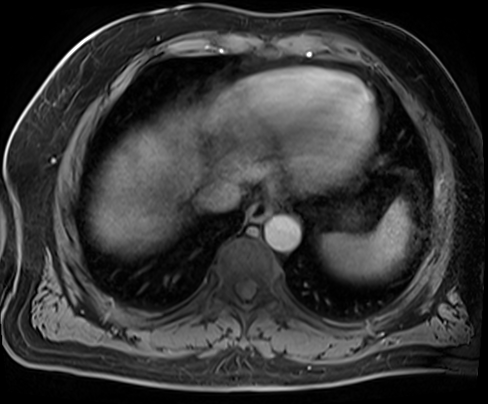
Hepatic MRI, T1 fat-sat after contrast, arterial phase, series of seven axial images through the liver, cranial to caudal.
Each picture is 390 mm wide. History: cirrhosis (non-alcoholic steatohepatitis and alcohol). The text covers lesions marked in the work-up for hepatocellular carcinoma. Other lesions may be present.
Image 1 of 7
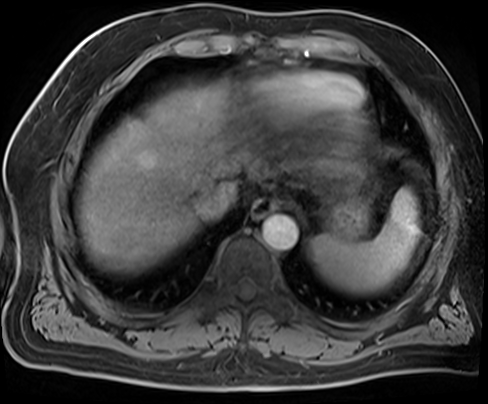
Image 2 of 7: An observation of 15 mm in segment VIII is hyperenhancing in the arterial phase.
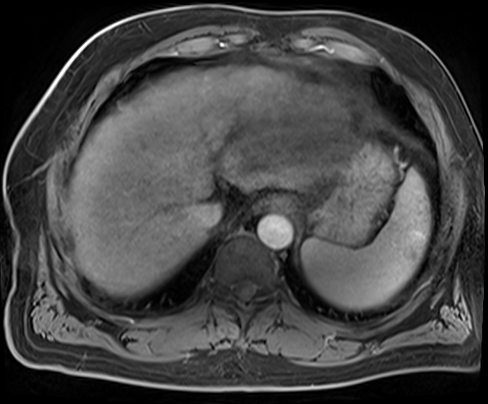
Image 3 of 7
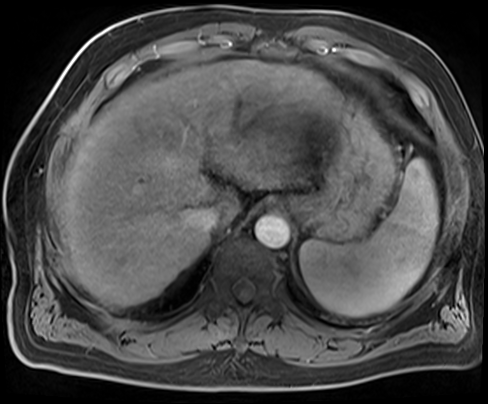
Image 4 of 7
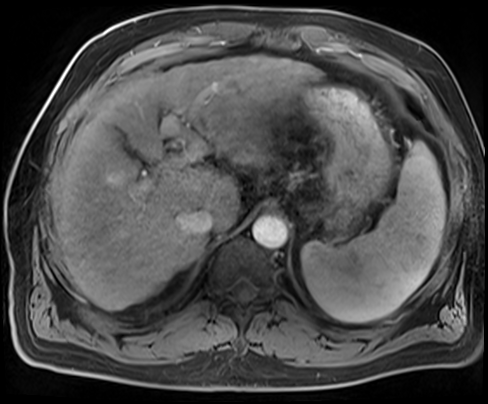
Image 5 of 7: An 18 mm observation in segment V is hyperintense in the arterial phase.
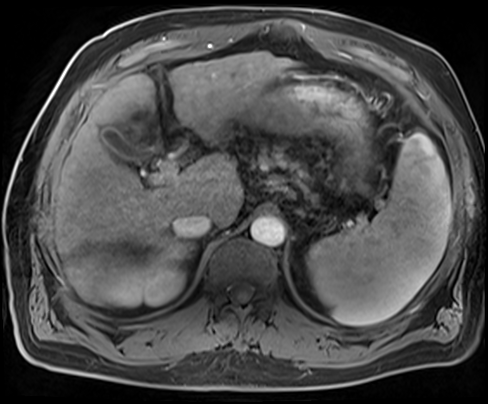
Image 6 of 7
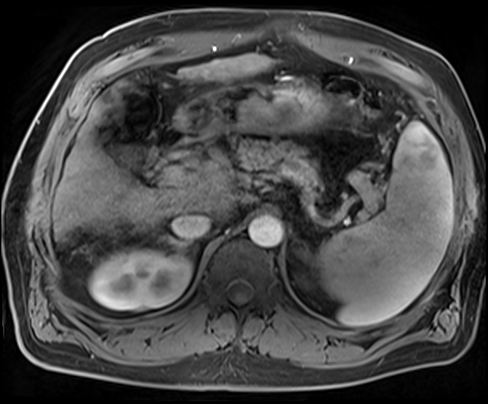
Image 7 of 7
Two lesions marked on this exam: 18 mm segment V observation, LR-3, biopsy-proven HCC; 15 mm segment VIII observation, LR-3, presumed dysplastic nodule. Single tumor, early stage by the Barcelona criteria. Background liver as recorded for the exam: moderate cirrhotic distortion.